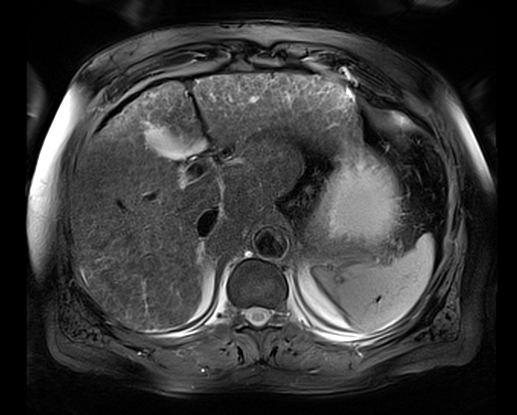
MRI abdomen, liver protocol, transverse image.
T2 with fat suppression.
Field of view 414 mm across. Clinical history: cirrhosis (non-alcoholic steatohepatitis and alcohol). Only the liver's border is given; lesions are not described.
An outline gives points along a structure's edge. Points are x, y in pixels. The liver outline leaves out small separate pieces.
The outline of the liver runs through (224, 76) (287, 76) (333, 85) (337, 88) (332, 105) (337, 121) (329, 134) (320, 139) (291, 169) (282, 186) (256, 210) (233, 243) (222, 252) (207, 255) (203, 259) (195, 296) (184, 313) (164, 322) (130, 317) (114, 308) (94, 287) (86, 273) (74, 229) (77, 185) (89, 148) (92, 141) (138, 99) (172, 85) (185, 88) (201, 134) (185, 135) (159, 122) (149, 121) (143, 127) (142, 139) (160, 160) (178, 163) (174, 180) (182, 190) (187, 190) (207, 178) (213, 178) (216, 205) (204, 209) (195, 224) (195, 234) (201, 239) (207, 239) (226, 217) (231, 204) (229, 167) (242, 165) (248, 158) (245, 153) (234, 151) (237, 139) (224, 142) (217, 139) (194, 87) (202, 79).